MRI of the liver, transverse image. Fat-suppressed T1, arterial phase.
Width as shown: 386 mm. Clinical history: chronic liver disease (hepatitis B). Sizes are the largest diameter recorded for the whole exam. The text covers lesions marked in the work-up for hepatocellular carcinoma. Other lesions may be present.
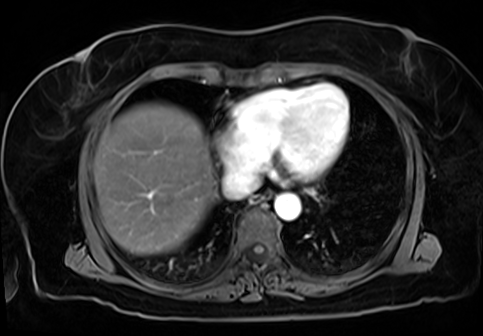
No HCC was found on this exam.